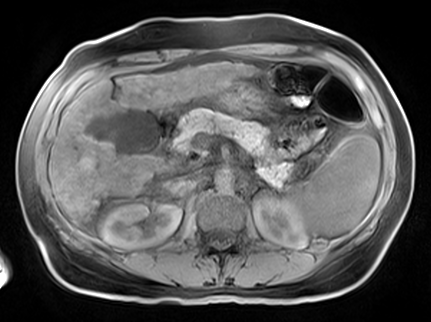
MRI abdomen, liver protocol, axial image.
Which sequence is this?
Fat-suppressed T1 before contrast.
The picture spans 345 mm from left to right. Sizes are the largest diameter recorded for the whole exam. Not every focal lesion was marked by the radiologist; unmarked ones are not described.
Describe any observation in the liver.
Lesion of 16 mm in segment 5. It has high signal on pre-contrast T1.
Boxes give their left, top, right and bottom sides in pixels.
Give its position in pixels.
Bounding box of the lesion: left=80, top=159, right=93, bottom=174.
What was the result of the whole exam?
On the whole exam it was read as LI-RADS category LR-3 (intermediate probability of malignancy). The radiologist's working diagnosis was a dysplastic nodule.